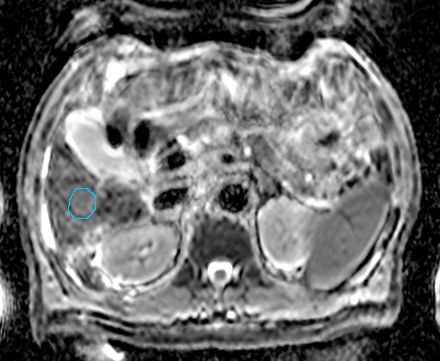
MRI abdomen, liver protocol, transverse image.
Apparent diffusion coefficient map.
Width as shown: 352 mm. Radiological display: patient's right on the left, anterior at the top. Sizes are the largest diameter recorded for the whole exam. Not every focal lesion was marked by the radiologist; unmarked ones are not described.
{"findings": "There is a lesion of 30 mm in segment V. It can be seen on the ADC map. It is cut away from its widest part here.",
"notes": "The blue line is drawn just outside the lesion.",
"impression": "On the whole exam it was read as LI-RADS category LR-5 (definitely HCC). HCC by imaging criteria."}